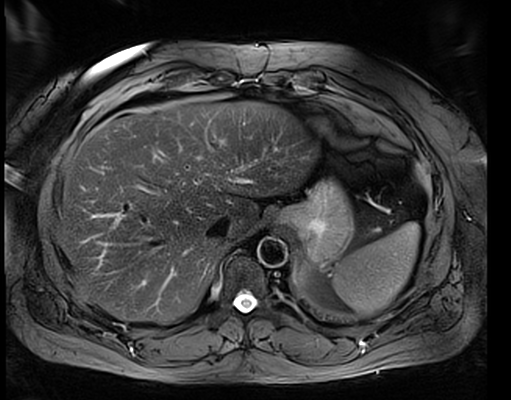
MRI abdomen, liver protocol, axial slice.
T2 fat-sat.
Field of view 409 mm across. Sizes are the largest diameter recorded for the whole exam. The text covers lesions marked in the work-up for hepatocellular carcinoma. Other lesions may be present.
- Impression: No hepatocellular carcinoma was diagnosed in this patient. No cirrhosis was recorded.
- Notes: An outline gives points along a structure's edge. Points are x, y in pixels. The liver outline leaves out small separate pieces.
The outline of the liver runs through 245,101 259,102 285,112 296,122 302,133 310,142 314,151 314,162 305,174 300,186 292,187 270,195 250,195 238,192 225,192 222,195 225,198 242,199 252,204 256,210 256,220 255,223 237,239 228,239 232,230 232,223 224,214 220,214 205,229 203,235 205,237 217,237 222,243 222,250 199,299 190,311 166,323 155,322 149,319 128,319 106,309 89,297 79,285 75,267 62,242 68,185 73,168 86,144 99,131 110,124 133,116 154,115 156,113 185,109 187,107 211,107 214,105 228,104 230,102.